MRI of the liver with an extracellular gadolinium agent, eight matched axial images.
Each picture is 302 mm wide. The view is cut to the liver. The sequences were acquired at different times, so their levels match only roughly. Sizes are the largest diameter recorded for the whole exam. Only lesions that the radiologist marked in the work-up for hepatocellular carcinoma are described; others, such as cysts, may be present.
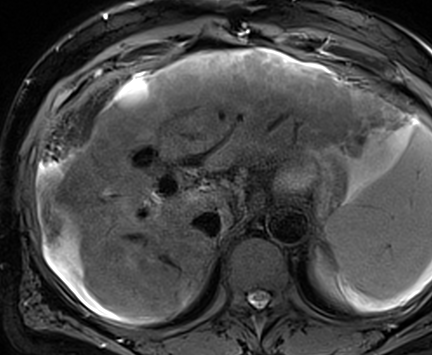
1. T2 with fat suppression.
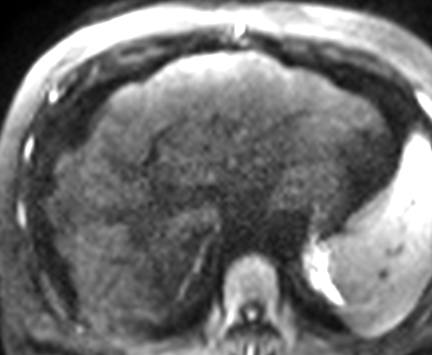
2. Diffusion-weighted, high b-value (b = 800 s/mm²).
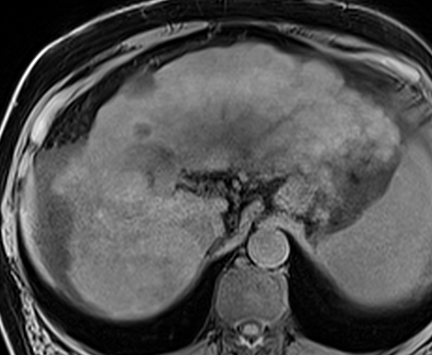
3. Pre-contrast T1 with fat suppression.
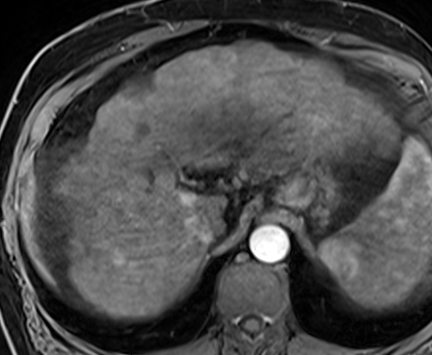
4. First of three arterial acquisitions.
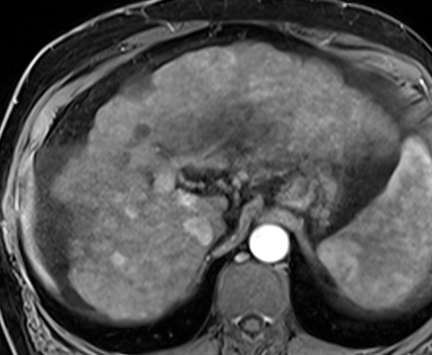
5. Second of three arterial acquisitions.
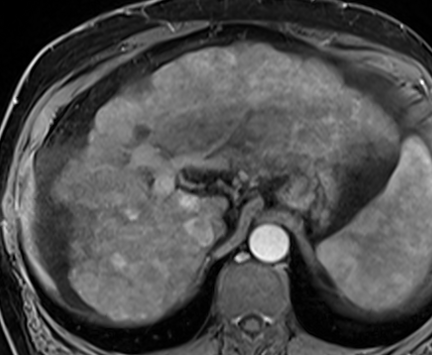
6. Third of three arterial acquisitions.
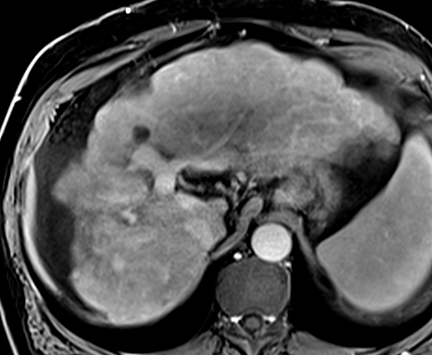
7. Portal venous phase T1 with fat suppression.
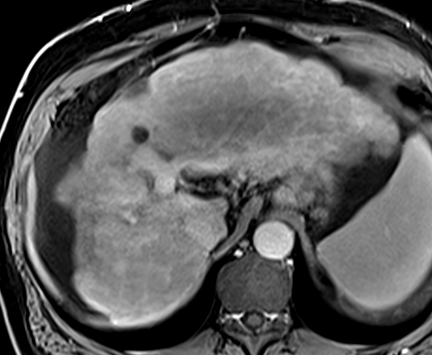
8. T1 fat-sat after contrast, delayed phase.
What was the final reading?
No hepatocellular carcinoma was diagnosed in this patient. Known cirrhosis.